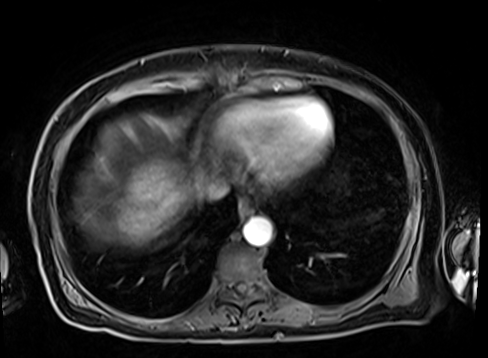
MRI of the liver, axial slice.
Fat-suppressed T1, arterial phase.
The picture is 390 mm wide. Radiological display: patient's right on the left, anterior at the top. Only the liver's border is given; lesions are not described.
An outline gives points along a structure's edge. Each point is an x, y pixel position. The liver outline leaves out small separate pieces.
Liver outline: 189,149 197,152 202,160 203,165 212,179 213,183 210,188 180,219 169,229 162,232 155,240 140,248 126,243 112,231 107,223 110,216 113,198 122,185 124,177 130,167 137,160 146,156 181,152.